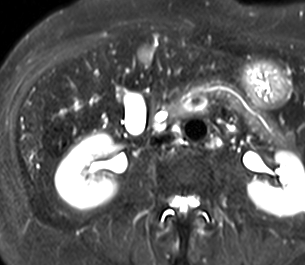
Liver MRI with gadolinium, six matched axial images.
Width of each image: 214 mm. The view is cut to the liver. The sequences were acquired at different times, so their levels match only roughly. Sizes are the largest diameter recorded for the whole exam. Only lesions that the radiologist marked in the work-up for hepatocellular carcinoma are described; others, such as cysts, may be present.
1. Fat-suppressed T2. A 14 mm segment 4 nodule is brighter than the liver on T2.
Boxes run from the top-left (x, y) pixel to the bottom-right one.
The nodule lies within (138, 45) to (150, 62).
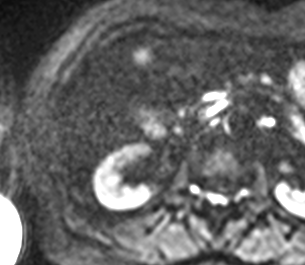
2. Diffusion-weighted, high b-value (b = 800). The nodule is much brighter than the liver on high b-value diffusion. Position of the nodule: (135, 49) to (146, 62).
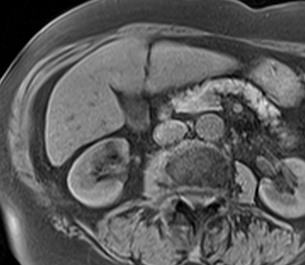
3. Unenhanced T1 fat-sat. The nodule is about isointense to the liver on pre-contrast T1. Position of the nodule: (135, 52) to (144, 64).
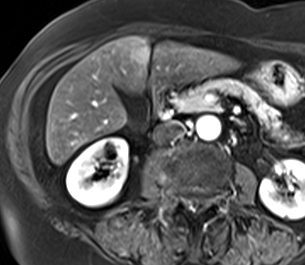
4. Arterial phase T1 with fat suppression. The nodule enhances more than the liver in the arterial phase. The nodule lies within (136, 48) to (147, 63).
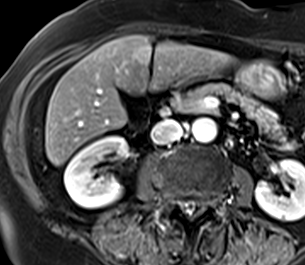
5. Portal venous phase T1 with fat suppression. The nodule is brighter than the liver in the portal venous phase. Bounding box of the nodule: (136, 46) to (149, 62).
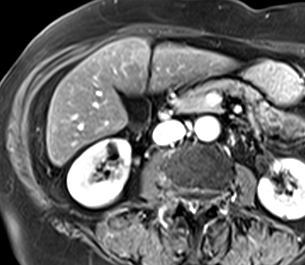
6. Fat-suppressed T1, delayed phase. The nodule is brighter than the liver in the delayed phase. Bounding box of the nodule: (136, 50) to (147, 64).
{"findings": "An enhancing capsule was recorded for this lesion. Washout was recorded for this lesion but is not obvious on these images.", "impression": "14 mm nodule in segment 4. Major LI-RADS features recorded: arterial phase hyperenhancement, washout and an enhancing capsule. LI-RADS LR-5. Biopsy showed well differentiated hepatocellular carcinoma."}